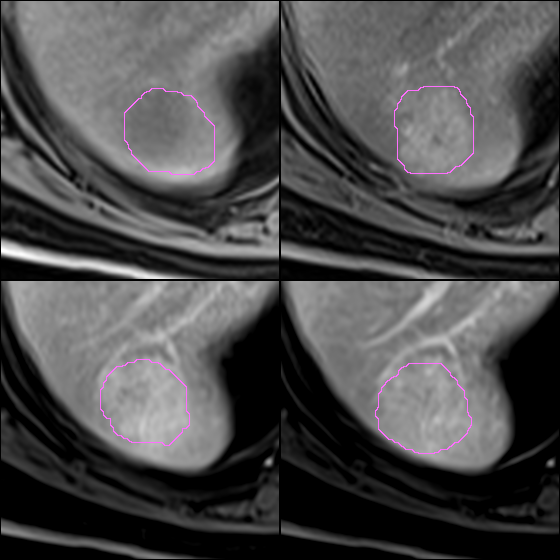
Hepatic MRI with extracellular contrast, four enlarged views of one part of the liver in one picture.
Top row, left to right: pre-contrast T1; arterial phase. Bottom row: portal venous phase; delayed phase.
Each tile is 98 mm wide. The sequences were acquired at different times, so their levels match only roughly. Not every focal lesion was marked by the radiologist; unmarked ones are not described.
There is a mass of 50 mm in segments 6 and 7. It is hypointense on pre-contrast T1. It is hyperenhancing in the arterial phase. It remains hyperintense to the liver in the portal venous phase without washout. It shows no washout in the delayed phase. The radiologist also recorded an enhancing capsule. It is cut away from its widest part on these views.
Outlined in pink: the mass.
Further features on the exam: necrosis. LI-RADS category LR-5 (definitely HCC). Diagnosed as hepatocellular carcinoma on imaging.